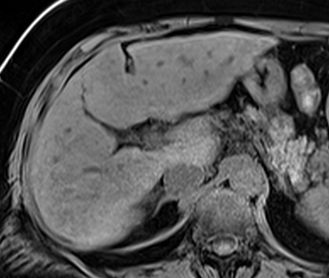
Liver MRI with gadolinium, six axial images at one level of the liver.
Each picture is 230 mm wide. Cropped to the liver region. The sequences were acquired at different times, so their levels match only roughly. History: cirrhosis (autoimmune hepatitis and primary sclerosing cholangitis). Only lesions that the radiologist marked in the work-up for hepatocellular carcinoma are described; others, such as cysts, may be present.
(1/6) Pre-contrast T1 with fat suppression.
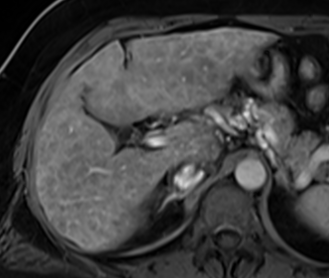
(2/6) T1 fat-sat, early after contrast.
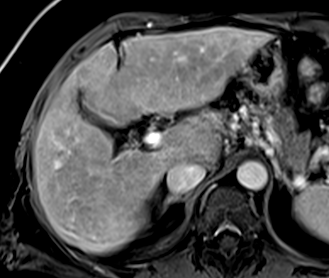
(3/6) Fat-suppressed T1, portal venous phase.
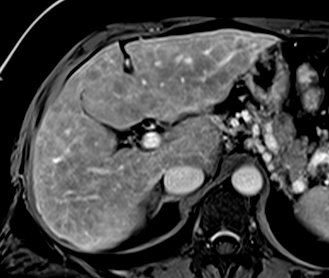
(4/6) T1 fat-sat after contrast, delayed phase.
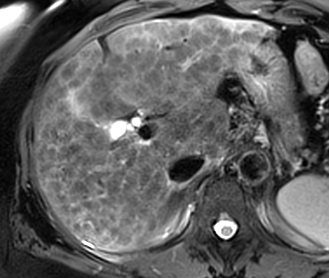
(5/6) Fat-suppressed T2.
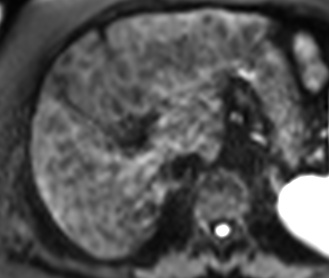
(6/6) Diffusion-weighted, high b-value, b800.
IMPRESSION: No hepatocellular carcinoma was diagnosed in this patient.